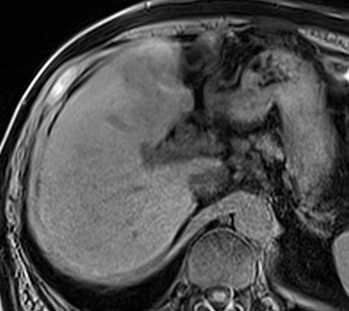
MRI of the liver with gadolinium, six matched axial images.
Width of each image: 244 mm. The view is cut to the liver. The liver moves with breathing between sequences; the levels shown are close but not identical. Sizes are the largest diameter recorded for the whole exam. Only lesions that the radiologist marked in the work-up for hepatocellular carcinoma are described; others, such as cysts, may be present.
Image 1 of 6: Pre-contrast T1 with fat suppression. The 9 mm observation in segment 8 has no correlate on pre-contrast T1.
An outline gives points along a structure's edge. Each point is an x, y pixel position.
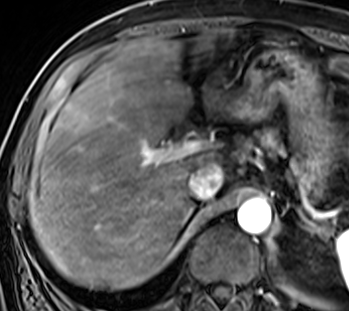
Image 2 of 6: Fat-suppressed T1, arterial phase. The 9 mm observation in segment 8 is hyperenhancing in the arterial phase. The outline of the 9 mm observation in segment 8 runs through 91,187 99,187 99,190 95,194 91,194.
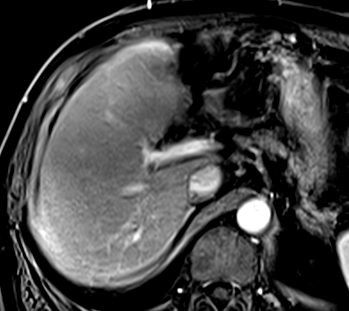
Image 3 of 6: Fat-suppressed T1, portal venous phase. The 9 mm observation in segment 8 is about isointense to the liver in the portal venous phase and shows no capsule. Outline of the 9 mm observation in segment 8: 96,186 100,190 97,194 94,193 94,188.
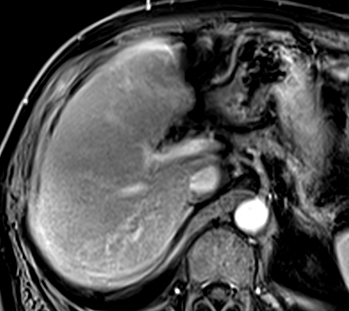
Image 4 of 6: Fat-suppressed T1, delayed phase. The 9 mm observation in segment 8 cannot be told from the liver in the delayed phase.
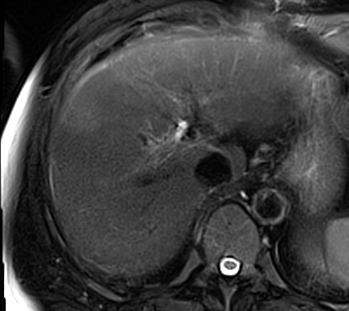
Image 5 of 6: T2 with fat suppression. The 9 mm observation in segment 8 has no correlate on T2.
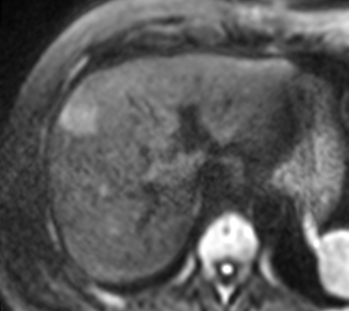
Image 6 of 6: Diffusion-weighted, high b-value, b800. The 9 mm observation in segment 8 has high signal on high b-value diffusion. Outline of the 9 mm observation in segment 8: 103,183 106,185 106,194 101,192 101,185.
- Findings: The radiologist also recorded washout in the portal venous phase, which is at most subtle on these images.
- Impression: Observation of 9 mm in segment 8. LI-RADS LR-4. The radiologist's working diagnosis was a dysplastic nodule. Also in view: a 35 mm observation in segment 8 (LR-5, biopsy-proven HCC).